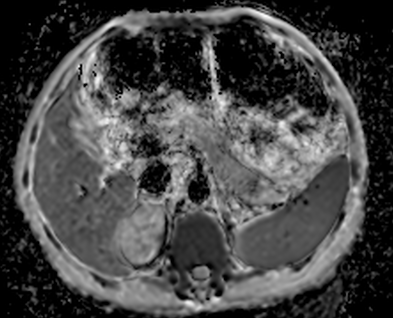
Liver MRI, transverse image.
Apparent diffusion coefficient map.
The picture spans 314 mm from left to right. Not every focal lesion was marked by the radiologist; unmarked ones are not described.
IMPRESSION: No HCC was found on this exam. No cirrhosis was recorded.